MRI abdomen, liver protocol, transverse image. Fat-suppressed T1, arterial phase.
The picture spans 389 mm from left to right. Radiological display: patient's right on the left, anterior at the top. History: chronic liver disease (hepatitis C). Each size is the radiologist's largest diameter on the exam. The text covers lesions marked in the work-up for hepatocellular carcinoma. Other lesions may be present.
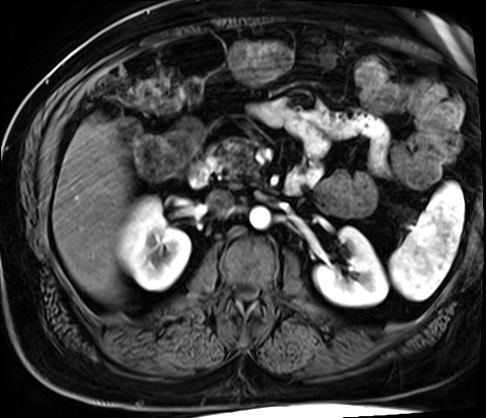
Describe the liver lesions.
This patient had no HCC.
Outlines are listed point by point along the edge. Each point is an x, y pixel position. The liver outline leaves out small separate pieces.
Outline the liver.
The liver's border passes through 98,108 105,111 109,117 115,121 126,144 128,166 132,172 132,182 125,200 117,230 116,269 123,287 123,295 117,300 108,299 91,292 70,271 58,241 55,229 55,218 53,216 53,207 58,184 67,160 71,143 83,123 94,115.